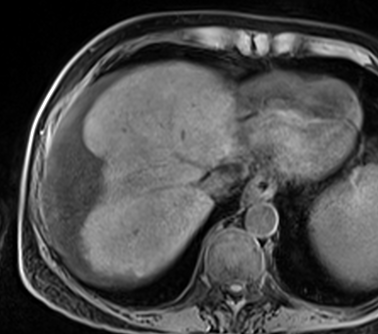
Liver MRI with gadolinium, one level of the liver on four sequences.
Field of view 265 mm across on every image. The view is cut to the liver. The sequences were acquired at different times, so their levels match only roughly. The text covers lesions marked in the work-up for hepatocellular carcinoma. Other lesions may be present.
1. Fat-suppressed T1 before contrast.
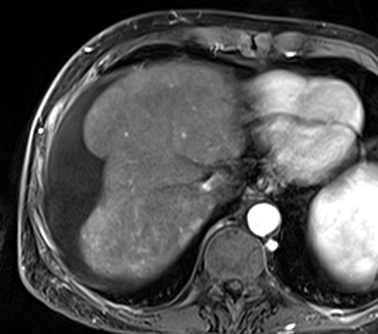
2. Fat-suppressed T1, arterial phase.
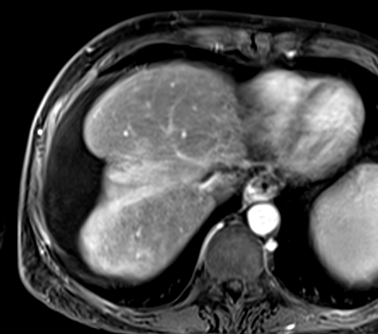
3. T1 fat-sat after contrast, portal venous phase.
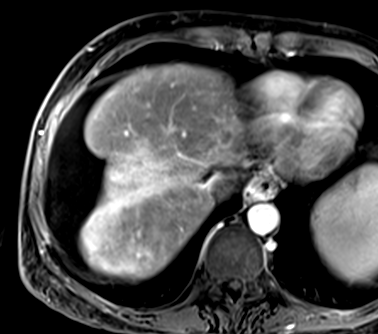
4. T1 fat-sat after contrast, delayed phase.
This patient had no HCC. Background: cirrhosis.